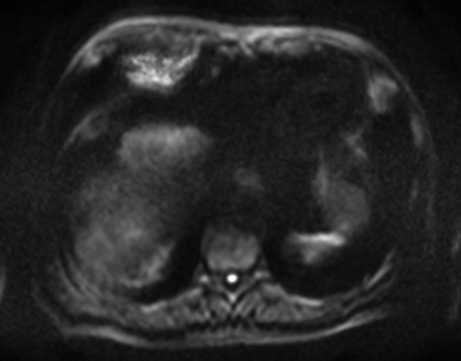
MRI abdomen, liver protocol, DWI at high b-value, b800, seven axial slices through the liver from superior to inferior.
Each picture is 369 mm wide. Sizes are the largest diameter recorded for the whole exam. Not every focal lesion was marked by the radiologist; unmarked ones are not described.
1.
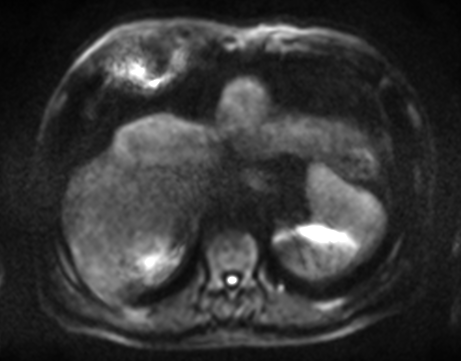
2.
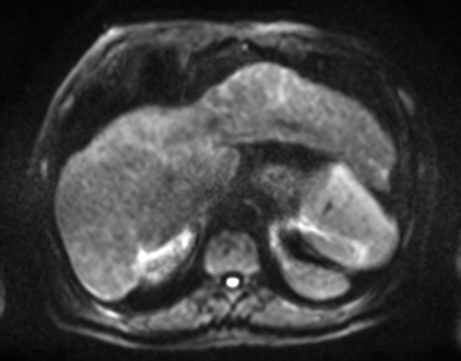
3.
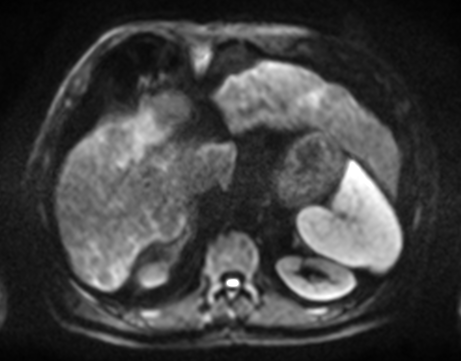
4.
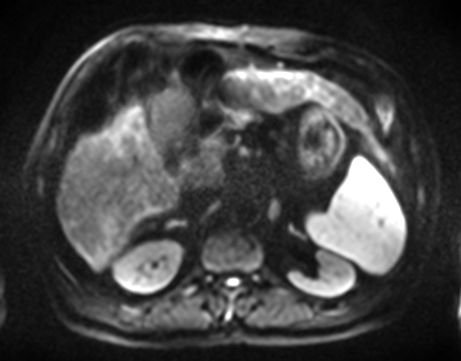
5.
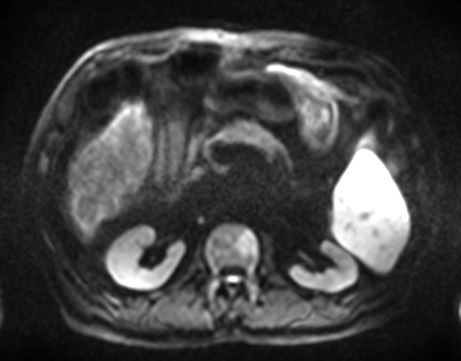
6.
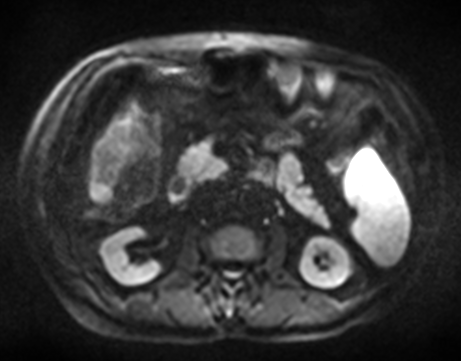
7. A 23 mm segment 6 lesion is hyperintense on high b-value diffusion.
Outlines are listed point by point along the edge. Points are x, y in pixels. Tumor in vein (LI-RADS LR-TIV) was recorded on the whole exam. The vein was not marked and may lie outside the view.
Outline of the lesion in segment 6: (90, 184) (104, 184) (113, 191) (113, 194) (109, 200) (104, 203) (94, 201) (88, 195) (88, 186).
FINDINGS: The 16 mm lesion in segment 7 cannot be told from the liver on high b-value diffusion.
Summary: Marked on the whole exam (two): 16 mm segment 7 lesion, LR-3, presumed dysplastic nodule; 23 mm segment 6 lesion, recorded as HCC. Recorded pattern: single tumor; Barcelona criteria: early stage. The liver is cirrhotic. The radiologist recorded extensive cirrhotic distortion and varices as a sign of portal hypertension.